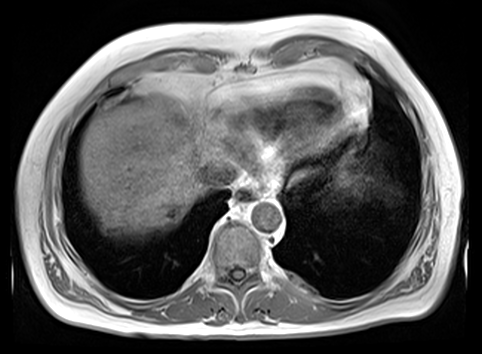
MRI of the liver, dual-echo T1, three levels, in-phase then opposed-phase.
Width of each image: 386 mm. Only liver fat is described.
Image 1 of 6: T1 in-phase.
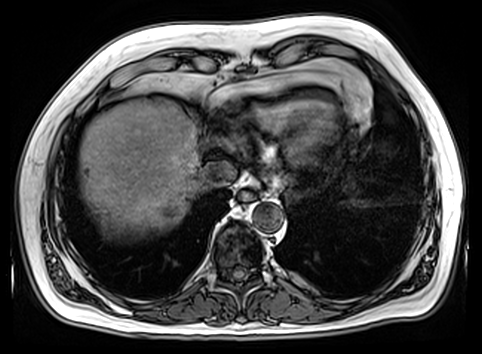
Image 2 of 6: T1 out-of-phase.
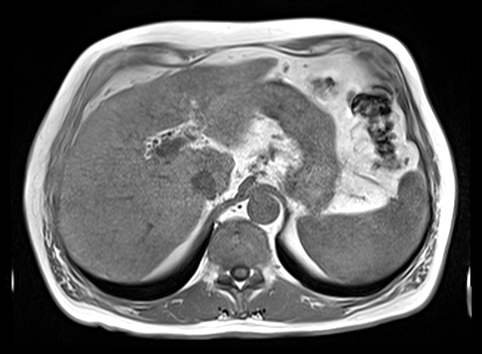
Image 3 of 6: T1 in-phase.
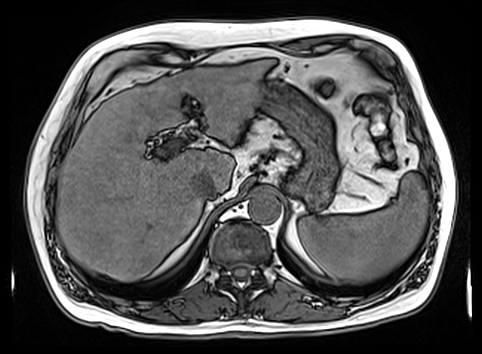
Image 4 of 6: T1 out-of-phase.
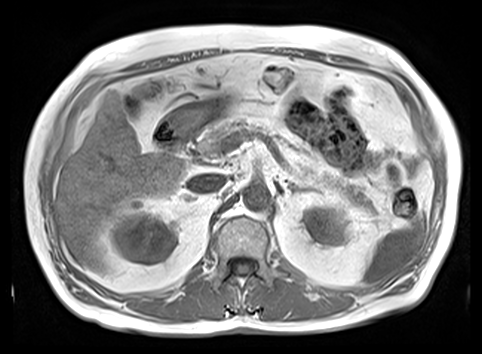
Image 5 of 6: T1 in-phase.
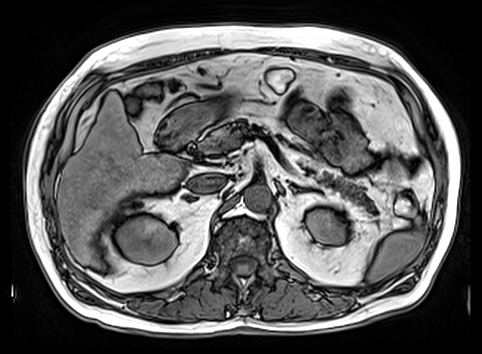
Image 6 of 6: T1 out-of-phase.
The liver keeps its signal on the opposed-phase images. No hepatic steatosis was recorded.